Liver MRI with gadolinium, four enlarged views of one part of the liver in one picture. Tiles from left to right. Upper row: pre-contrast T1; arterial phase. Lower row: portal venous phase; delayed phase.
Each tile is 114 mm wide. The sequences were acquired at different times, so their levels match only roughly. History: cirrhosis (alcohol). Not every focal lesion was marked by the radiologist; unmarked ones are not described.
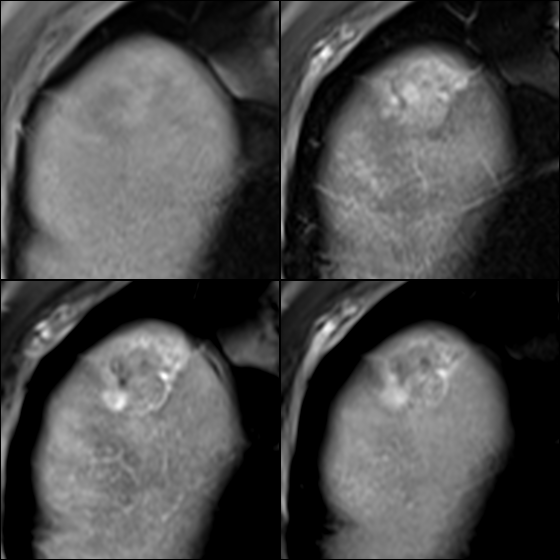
FINDINGS: An observation of 57 mm in segment VIII is seen. It is about isointense to the liver on pre-contrast T1. It shows arterial phase hyperenhancement. It has nearly the same signal as the liver in the portal venous phase. It is about isointense to the liver in the delayed phase. An enhancing capsule was recorded for this lesion. Washout was recorded for this lesion and is subtle at most on these views. It is cut away from its widest part on these views.
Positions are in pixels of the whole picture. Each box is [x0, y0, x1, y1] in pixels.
On the portal venous phase tile, the observation lies within [83, 329, 184, 412]. Position of the observation on the pre-contrast T1 tile: [79, 52, 168, 135].
Impression: 57 mm observation in segment VIII. Major features: arterial phase hyperenhancement, washout and an enhancing capsule. Further features on the exam: mosaic architecture and fat in the lesion. LR-5, definitely HCC. Diagnosed as hepatocellular carcinoma on imaging.